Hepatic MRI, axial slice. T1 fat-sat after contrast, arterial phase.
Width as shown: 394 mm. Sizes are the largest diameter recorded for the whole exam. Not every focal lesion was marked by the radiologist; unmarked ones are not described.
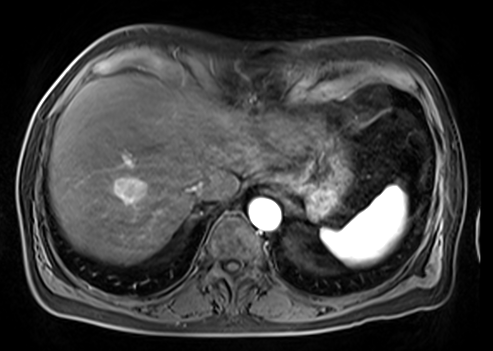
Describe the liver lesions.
A 3.0 cm lesion in segment 7 is seen. It is hyperenhancing in the arterial phase.
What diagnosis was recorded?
With all sequences, the radiologist's category is LI-RADS LR-5. Biopsy showed poorly differentiated hepatocellular carcinoma.